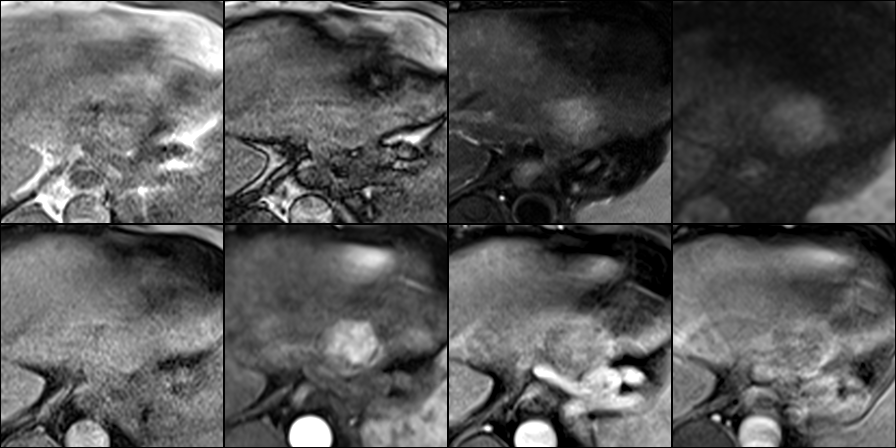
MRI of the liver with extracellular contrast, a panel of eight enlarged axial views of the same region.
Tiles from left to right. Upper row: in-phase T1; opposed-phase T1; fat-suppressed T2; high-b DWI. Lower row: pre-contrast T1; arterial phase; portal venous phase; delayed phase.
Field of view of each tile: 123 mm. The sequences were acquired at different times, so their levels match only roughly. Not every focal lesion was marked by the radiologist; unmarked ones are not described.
{"findings": "A 37 mm mass in segment 2 is seen. It is brighter than the liver on T2. It is brighter than the liver on high b-value diffusion. It is about isointense to the liver on pre-contrast T1. It enhances more than the liver in the arterial phase. It is brighter than the liver in the portal venous phase and has no enhancing capsule. It is about isointense to the liver in the delayed phase. The radiologist also recorded washout, which is at most subtle on these views.",
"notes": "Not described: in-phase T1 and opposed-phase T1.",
"impression": "37 mm mass in segment 2. Major features: arterial phase hyperenhancement and washout. LI-RADS category LR-5 (definitely HCC). HCC by imaging criteria."}